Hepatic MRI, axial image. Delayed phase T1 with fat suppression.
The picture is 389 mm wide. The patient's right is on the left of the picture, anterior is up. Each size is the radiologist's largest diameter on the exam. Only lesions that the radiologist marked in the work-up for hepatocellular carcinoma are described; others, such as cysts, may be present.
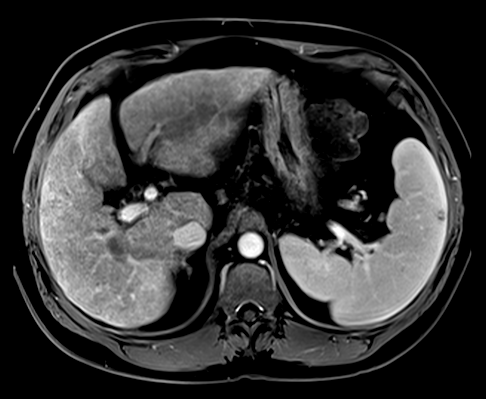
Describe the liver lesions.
There is a 29 mm nodule in segment 7. It washes out in the delayed phase. An enhancing capsule in the delayed phase was recorded for this lesion.
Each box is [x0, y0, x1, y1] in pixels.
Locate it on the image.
Position of the nodule: [105, 231, 129, 263].
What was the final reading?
With all sequences, the radiologist's category is LI-RADS LR-5. Diagnosed as hepatocellular carcinoma on imaging.